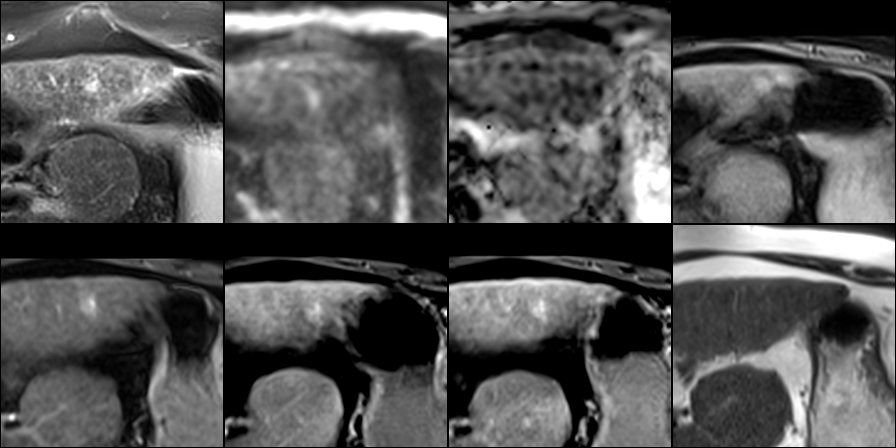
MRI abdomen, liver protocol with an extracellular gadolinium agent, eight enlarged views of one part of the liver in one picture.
Top row, left to right: fat-suppressed T2; high-b DWI; ADC map; pre-contrast T1. Bottom row: arterial phase; portal venous phase; delayed phase; T2 HASTE.
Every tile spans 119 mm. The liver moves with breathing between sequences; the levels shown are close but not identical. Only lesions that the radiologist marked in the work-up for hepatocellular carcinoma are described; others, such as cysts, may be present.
{"findings": "An observation of 12 mm in segment III is seen. It is hyperintense on T2. It is brighter than the liver on pre-contrast T1. It enhances more than the liver in the arterial phase. It is brighter than the liver in the portal venous phase and has no enhancing capsule. It is brighter than the liver in the delayed phase. It has no correlate on high b-value diffusion or on the ADC map. The radiologist also recorded washout, which is hard to see on these views. There is no restricted diffusion.",
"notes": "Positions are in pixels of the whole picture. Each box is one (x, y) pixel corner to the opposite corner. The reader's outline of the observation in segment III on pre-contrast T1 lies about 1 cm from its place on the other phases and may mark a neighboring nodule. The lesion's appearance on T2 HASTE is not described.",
"position": "On the pre-contrast T1 tile, the observation lies within (755, 76) to (769, 89).", "impression": "Observation of 12 mm in segment III. LR-5, definitely HCC. HCC by imaging criteria."}